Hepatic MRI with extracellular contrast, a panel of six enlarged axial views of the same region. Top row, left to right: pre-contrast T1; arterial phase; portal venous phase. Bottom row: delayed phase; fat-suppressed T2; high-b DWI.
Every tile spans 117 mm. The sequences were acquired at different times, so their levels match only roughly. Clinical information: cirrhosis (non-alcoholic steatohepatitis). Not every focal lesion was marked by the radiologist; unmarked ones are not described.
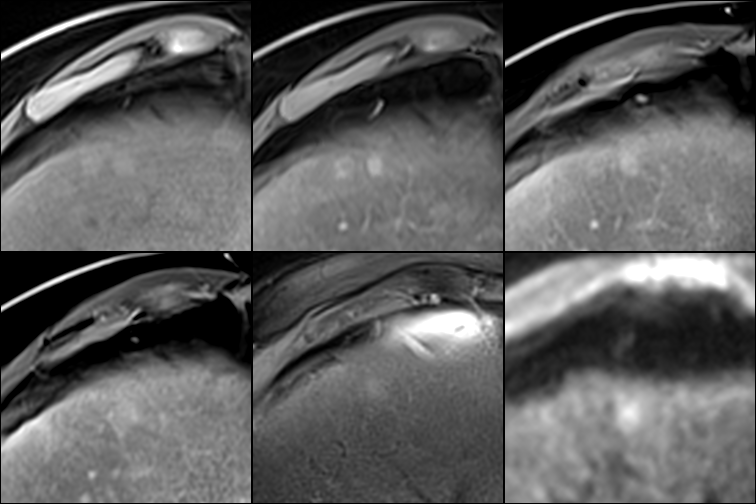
{"findings": "There is a nodule in segment II. It can be seen on pre-contrast T1. It is hyperenhancing in the arterial phase. It remains hyperintense to the liver in the portal venous phase without washout and shows no capsule. It remains hyperintense to the liver in the delayed phase without washout. It has high signal on high b-value diffusion. It is not visible on T2. These views pass off its widest part.",
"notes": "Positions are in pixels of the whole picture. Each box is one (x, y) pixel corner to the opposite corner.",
"position": "Position of the nodule on the pre-contrast T1 tile: (112, 156) to (133, 177).", "impression": "Nodule in segment II. Major LI-RADS features recorded: arterial phase hyperenhancement. LR-4, probably HCC. The major features alone give LR-3; ancillary features allow a step up to LR-4. Recorded as a presumed dysplastic nodule; not diagnosed as HCC."}